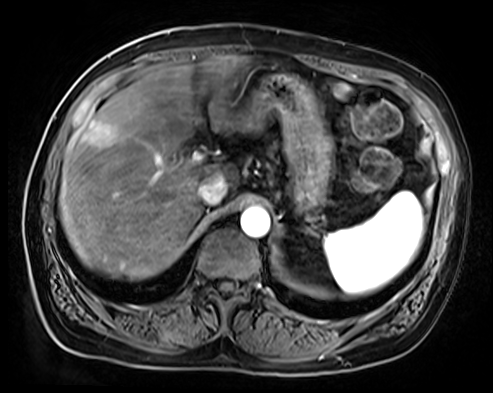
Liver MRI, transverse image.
Fat-suppressed T1, arterial phase.
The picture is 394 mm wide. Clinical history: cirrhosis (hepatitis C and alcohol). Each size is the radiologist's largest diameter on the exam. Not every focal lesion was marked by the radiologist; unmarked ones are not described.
FINDINGS: This image shows a 35 mm segment 8 lesion. It is hyperenhancing in the arterial phase. A 9 mm segment 8 lesion is seen. It enhances more than the liver in the arterial phase.
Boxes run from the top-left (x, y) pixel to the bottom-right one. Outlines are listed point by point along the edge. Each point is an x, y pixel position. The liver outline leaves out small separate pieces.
The 35 mm lesion in segment 8 lies within (80, 120) to (119, 151). Position of the 9 mm lesion in segment 8: (112, 192) to (120, 199).
Summary: Whole exam. The 35 mm lesion in segment 8: LR-5, biopsy-proven HCC. The 9 mm lesion in segment 8: LR-4, presumed dysplastic nodule.
Liver outline: 235,57 250,57 237,78 229,86 229,93 221,126 216,130 212,123 209,97 203,103 202,124 200,129 196,134 186,138 176,149 177,154 183,159 183,161 192,167 207,167 216,164 230,165 234,174 233,190 230,184 229,174 225,168 217,167 205,172 197,181 195,186 196,197 201,206 200,211 190,224 181,244 165,262 152,269 139,272 114,270 105,266 93,256 80,239 74,227 68,207 70,172 79,142 87,127 110,100 118,94 132,88 145,78 171,70 185,69 210,61.